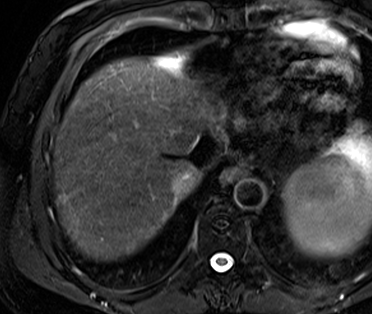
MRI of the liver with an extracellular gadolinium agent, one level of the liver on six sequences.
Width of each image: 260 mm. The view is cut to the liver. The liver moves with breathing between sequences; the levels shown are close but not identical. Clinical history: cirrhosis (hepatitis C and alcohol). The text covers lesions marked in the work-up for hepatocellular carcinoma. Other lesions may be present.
(1/6) T2 with fat suppression. A lesion of 32 mm in segment VII is hyperintense on T2.
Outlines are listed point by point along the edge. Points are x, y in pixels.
The outline of the lesion runs through 188,163 191,163 195,167 197,173 201,173 200,183 187,195 177,195 171,187 171,184 177,176 179,169.
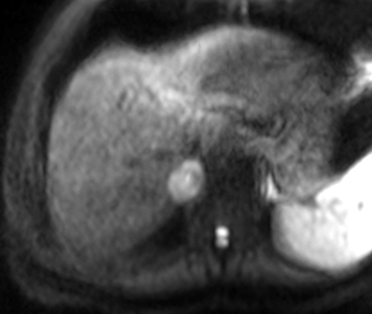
(2/6) DWI at high b-value (b = 600). The lesion has high signal on high b-value diffusion. Outline of the lesion: 187,161 199,161 201,163 205,183 197,196 176,203 170,190 170,181 172,174.
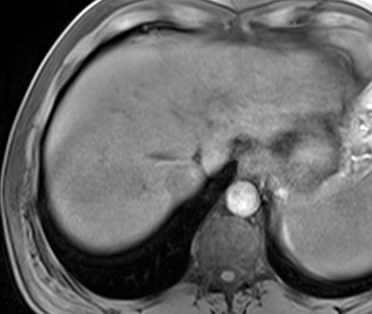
(3/6) Fat-suppressed T1 before contrast. The lesion has low signal on pre-contrast T1. The outline of the lesion runs through 179,166 196,168 203,175 201,186 191,192 186,199 176,199 168,186 170,175 174,169.
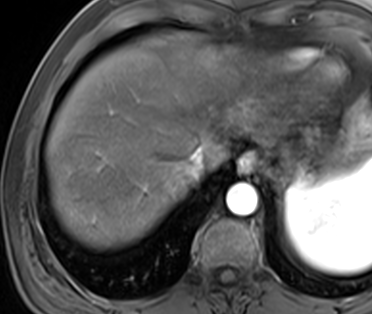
(4/6) Arterial phase T1 with fat suppression. The lesion enhances more than the liver in the arterial phase. The outline of the lesion runs through 176,164 188,164 198,170 198,176 200,178 198,183 182,197 172,197 166,191 166,182 172,172 172,168 175,167.
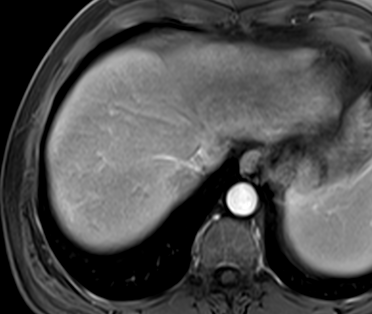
(5/6) T1 fat-sat after contrast, portal venous phase. The lesion is darker than the liver in the portal venous phase (washout). Outline of the lesion: 184,165 188,167 197,167 202,175 202,181 192,191 184,195 178,195 170,187 170,177.
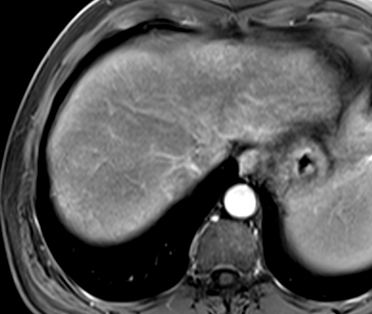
(6/6) T1 fat-sat after contrast, delayed phase. The lesion shows subtle washout in the delayed phase and has an enhancing capsule. Outline of the lesion: 179,167 193,169 197,173 197,181 180,194 168,194 164,185 165,177 172,170.
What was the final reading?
Lesion of 32 mm in segment VII. LR-5 (definitely HCC). Biopsy: moderately differentiated hepatocellular carcinoma.